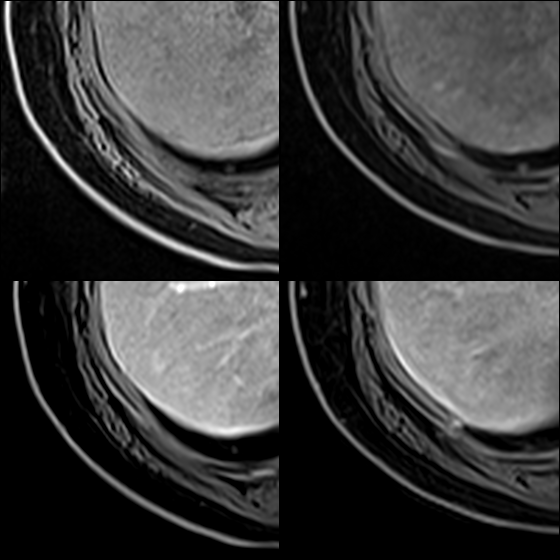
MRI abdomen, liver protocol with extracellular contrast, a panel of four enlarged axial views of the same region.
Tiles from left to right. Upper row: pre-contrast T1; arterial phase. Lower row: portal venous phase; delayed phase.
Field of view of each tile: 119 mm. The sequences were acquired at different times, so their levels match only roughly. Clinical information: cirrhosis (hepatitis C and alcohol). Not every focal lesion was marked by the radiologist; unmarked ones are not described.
{"findings": "A 6 mm segment VI observation is seen. It shows arterial phase hyperenhancement. It stays brighter than the liver in the portal venous phase (no washout) and shows no capsule. It cannot be told from the liver on pre-contrast T1 or in the delayed phase.", "impression": "6 mm observation in segment VI. LI-RADS LR-4. The major features alone give LR-3; ancillary features allow a step up to LR-4. Recorded as a presumed dysplastic nodule; not diagnosed as HCC."}